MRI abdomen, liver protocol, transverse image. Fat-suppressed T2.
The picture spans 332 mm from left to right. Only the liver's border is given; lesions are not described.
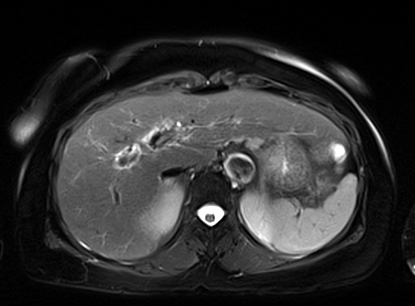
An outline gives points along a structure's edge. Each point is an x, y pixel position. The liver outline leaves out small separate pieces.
The liver's border passes through (174, 92) (191, 97) (205, 97) (229, 92) (260, 92) (274, 95) (317, 112) (338, 127) (344, 133) (349, 144) (343, 140) (332, 138) (309, 141) (296, 135) (280, 134) (257, 146) (248, 146) (244, 139) (231, 139) (224, 146) (213, 146) (206, 161) (199, 166) (193, 164) (189, 166) (169, 166) (160, 170) (154, 195) (137, 215) (139, 225) (154, 239) (155, 245) (152, 250) (131, 254) (114, 254) (101, 250) (82, 239) (74, 231) (62, 210) (59, 201) (59, 170) (65, 152) (83, 126) (96, 115) (133, 98) (162, 98).